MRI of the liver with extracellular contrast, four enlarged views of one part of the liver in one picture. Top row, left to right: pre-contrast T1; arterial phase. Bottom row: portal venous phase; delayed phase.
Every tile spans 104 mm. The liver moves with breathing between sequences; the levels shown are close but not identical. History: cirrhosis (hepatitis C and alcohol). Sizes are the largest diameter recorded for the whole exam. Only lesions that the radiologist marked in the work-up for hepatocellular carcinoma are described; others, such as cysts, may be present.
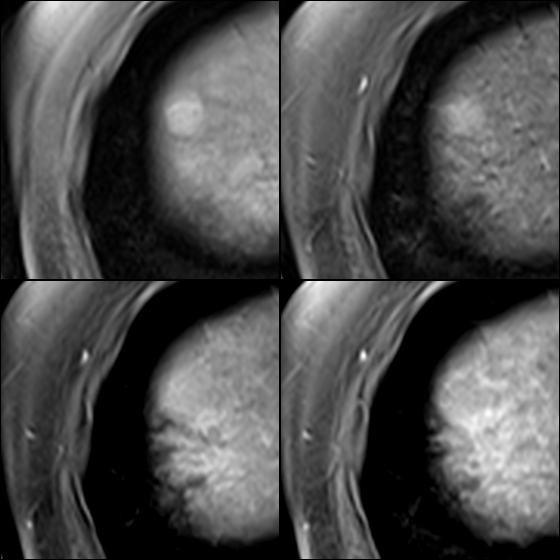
FINDINGS: A 16 mm segment VIII nodule is seen. It is brighter than the liver on pre-contrast T1. It shows arterial phase hyperenhancement. It is about isointense to the liver in the delayed phase and has no enhancing capsule. It has no correlate in the portal venous phase. The radiologist also recorded washout in the delayed phase, which is at most subtle on these views.
Summary: 16 mm segment VIII nodule. LR-5, definitely HCC. Diagnosed as hepatocellular carcinoma on imaging.